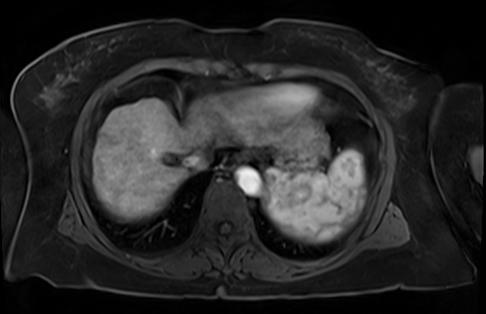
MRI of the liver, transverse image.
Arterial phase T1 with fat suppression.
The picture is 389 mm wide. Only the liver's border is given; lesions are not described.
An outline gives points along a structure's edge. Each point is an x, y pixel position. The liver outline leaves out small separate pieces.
The outline of the liver runs through 197,98 199,98 210,112 218,118 217,129 212,137 199,148 194,148 184,154 159,151 158,158 161,163 169,168 183,169 184,174 182,177 160,204 147,214 141,217 126,217 116,213 104,199 96,174 97,149 101,134 109,118 114,112 124,106 134,106 146,102 161,102 168,106 175,119 183,125 187,121 193,103.